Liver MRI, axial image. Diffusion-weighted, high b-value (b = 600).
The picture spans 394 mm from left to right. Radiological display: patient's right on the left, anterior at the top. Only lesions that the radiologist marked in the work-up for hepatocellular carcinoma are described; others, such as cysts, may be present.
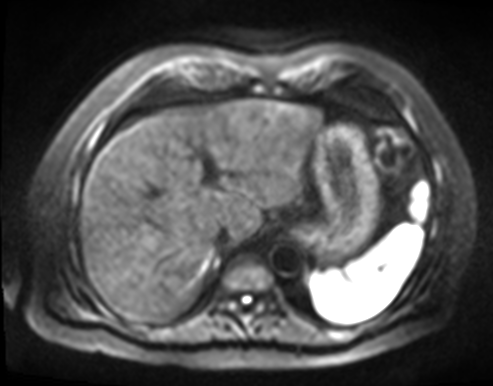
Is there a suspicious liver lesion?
No HCC was found on this exam. Background: cirrhosis.